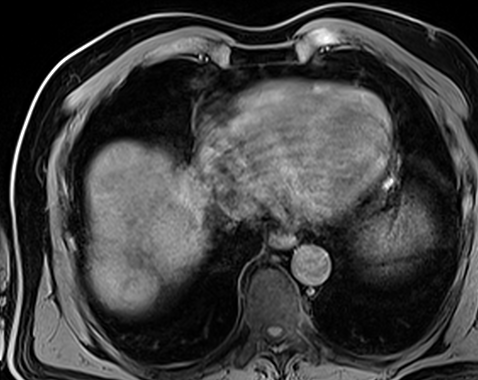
Liver MRI with gadolinium, four axial images at one level of the liver.
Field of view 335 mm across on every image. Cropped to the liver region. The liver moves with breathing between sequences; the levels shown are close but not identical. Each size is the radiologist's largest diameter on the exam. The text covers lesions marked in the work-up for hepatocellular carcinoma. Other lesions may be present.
(1/4) Fat-suppressed T1 before contrast. A 7.0 cm segment 8 lesion has nearly the same signal as the liver on pre-contrast T1.
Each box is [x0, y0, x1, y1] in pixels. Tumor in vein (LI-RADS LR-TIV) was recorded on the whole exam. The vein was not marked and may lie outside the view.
The lesion lies within [96, 150, 161, 214].
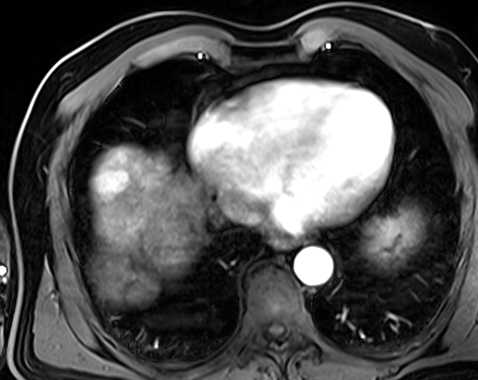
(2/4) Arterial phase T1 with fat suppression. The lesion is hyperenhancing in the arterial phase. Position of the lesion: [94, 150, 159, 206].
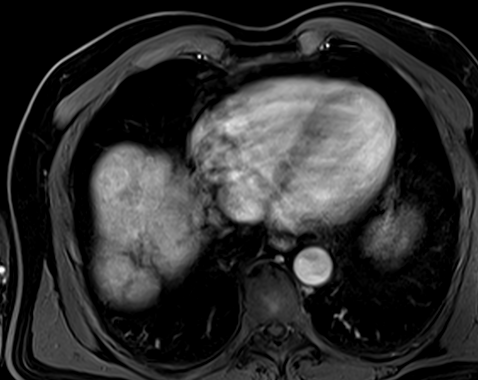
(3/4) Portal venous phase T1 with fat suppression. The lesion is brighter than the liver in the portal venous phase. Bounding box of the lesion: [96, 149, 164, 210].
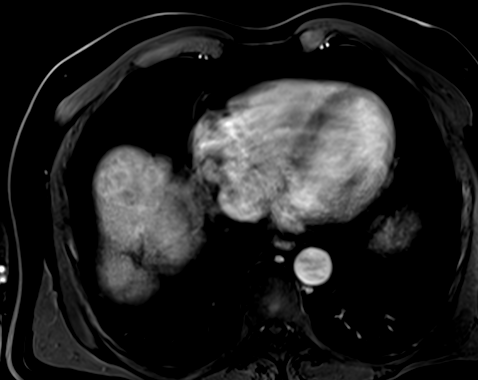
(4/4) Fat-suppressed T1, delayed phase. The lesion has nearly the same signal as the liver in the delayed phase. Bounding box of the lesion: [96, 152, 161, 209].
The radiologist also recorded an enhancing capsule. Washout was recorded for this lesion and is subtle at most on these images. These views pass off its widest part. Further features on the exam: mosaic architecture, blood products in the lesion and necrosis. Recorded diagnosis: HCC.